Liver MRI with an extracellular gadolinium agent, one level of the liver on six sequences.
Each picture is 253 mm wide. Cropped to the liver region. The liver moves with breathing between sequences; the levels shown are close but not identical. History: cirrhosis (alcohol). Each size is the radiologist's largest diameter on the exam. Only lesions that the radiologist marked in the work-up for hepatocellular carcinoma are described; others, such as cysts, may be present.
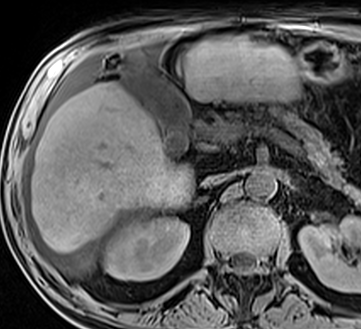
Image 1: Fat-suppressed T1 before contrast.
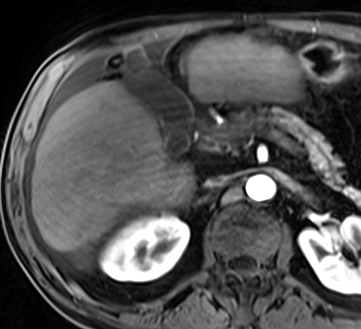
Image 2: First of three arterial acquisitions.
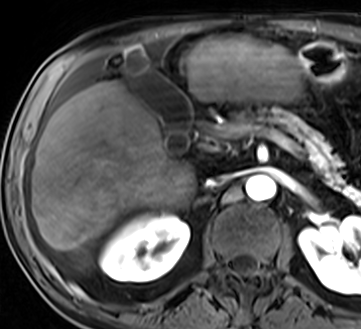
Image 3: Arterial phase, second of three in one breath-hold.
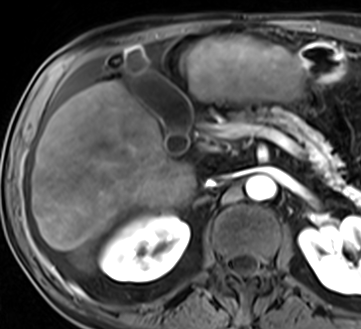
Image 4: Third of three arterial acquisitions.
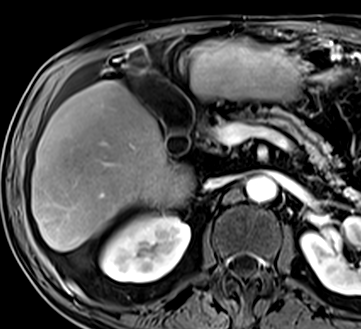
Image 5: Fat-suppressed T1, portal venous phase.
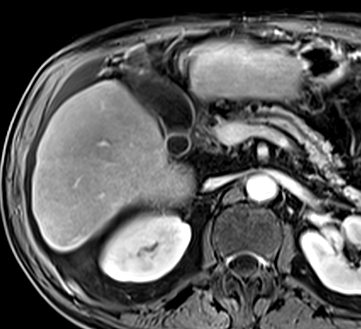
Image 6: T1 fat-sat after contrast, delayed phase.
{"impression": "This patient had no HCC."}